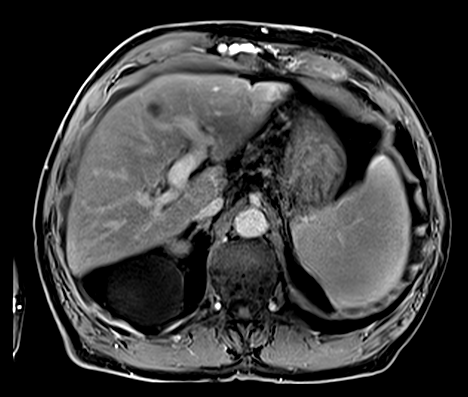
Hepatic MRI, axial image.
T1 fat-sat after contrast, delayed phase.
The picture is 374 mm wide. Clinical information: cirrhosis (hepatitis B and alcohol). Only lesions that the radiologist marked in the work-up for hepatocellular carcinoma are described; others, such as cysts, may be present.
This patient had no HCC.